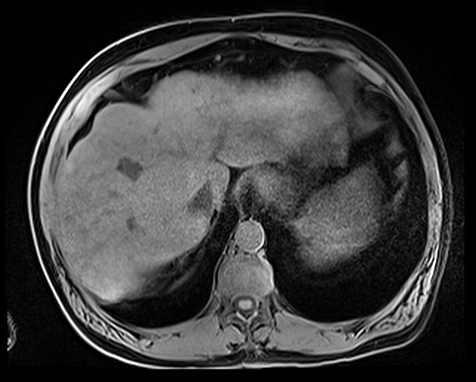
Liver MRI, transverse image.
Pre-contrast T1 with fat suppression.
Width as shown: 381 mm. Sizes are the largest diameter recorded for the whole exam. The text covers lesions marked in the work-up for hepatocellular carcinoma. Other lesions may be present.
Nodule of 1.5 cm in segment 8. It is brighter than the liver on pre-contrast T1.
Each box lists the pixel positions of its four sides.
Position of the nodule: left=64, top=160, right=76, bottom=172. Reading of the full exam: LR-5 (definitely HCC). Diagnosed as hepatocellular carcinoma on imaging.